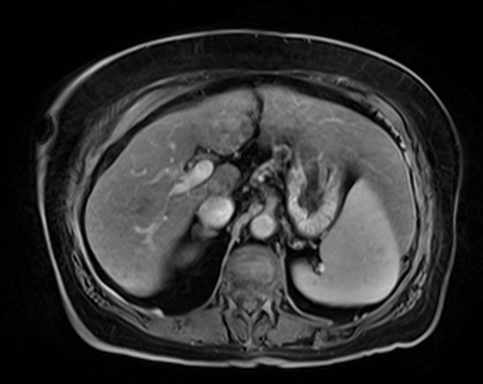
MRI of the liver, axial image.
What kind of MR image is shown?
Arterial phase T1 with fat suppression.
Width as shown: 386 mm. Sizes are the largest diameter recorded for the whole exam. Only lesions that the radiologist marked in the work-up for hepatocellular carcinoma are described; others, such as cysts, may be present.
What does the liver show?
4.4 cm mass in segment 4. It enhances more than the liver in the arterial phase.
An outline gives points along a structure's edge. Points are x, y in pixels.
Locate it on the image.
The outline of the mass runs through (230, 112) (244, 115) (251, 124) (252, 132) (250, 137) (246, 138) (238, 148) (230, 152) (220, 152) (213, 149) (207, 142) (208, 124) (210, 119) (215, 115).
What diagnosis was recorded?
With all sequences, the radiologist's category is LR-5, definitely HCC. Diagnosed as hepatocellular carcinoma on imaging.